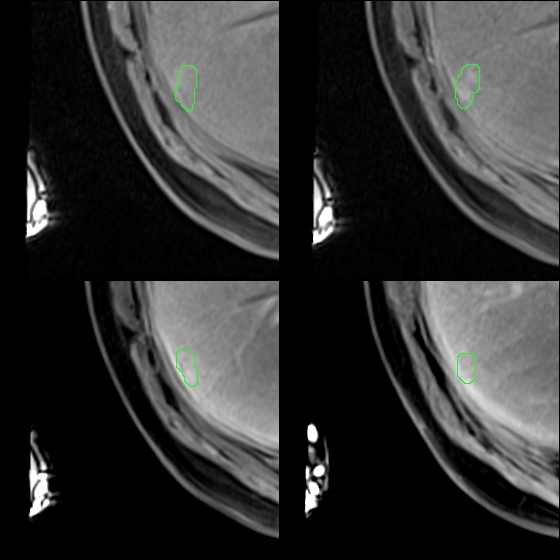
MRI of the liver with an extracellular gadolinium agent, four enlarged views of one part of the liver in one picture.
Top row, left to right: pre-contrast T1; arterial phase. Bottom row: portal venous phase; delayed phase.
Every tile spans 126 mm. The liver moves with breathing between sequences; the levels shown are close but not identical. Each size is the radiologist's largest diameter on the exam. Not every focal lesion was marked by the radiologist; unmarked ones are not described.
Description: This image shows a 19 mm segment 7 nodule. It has nearly the same signal as the liver on pre-contrast T1. It is hyperenhancing in the arterial phase. It is brighter than the liver in the portal venous phase. It has nearly the same signal as the liver in the delayed phase. The radiologist also recorded an enhancing capsule in the portal venous phase. Washout in the portal venous phase was recorded for this lesion but is not obvious on these views.
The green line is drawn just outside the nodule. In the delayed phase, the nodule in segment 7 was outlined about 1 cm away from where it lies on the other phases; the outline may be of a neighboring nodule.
Conclusion: 19 mm segment 7 nodule. Major features: arterial phase hyperenhancement, washout and an enhancing capsule. LI-RADS LR-5. Biopsy: well differentiated hepatocellular carcinoma.